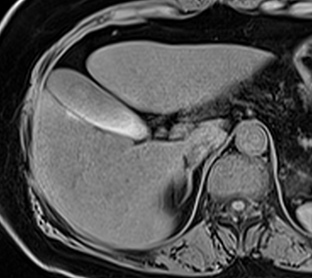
MRI of the liver with an extracellular gadolinium agent, four matched axial images.
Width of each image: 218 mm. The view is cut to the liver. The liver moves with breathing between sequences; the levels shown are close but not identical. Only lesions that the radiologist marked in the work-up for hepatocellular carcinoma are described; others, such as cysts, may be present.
Image 1 of 4: Pre-contrast T1 with fat suppression.
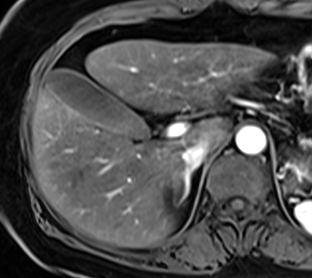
Image 2 of 4: Fat-suppressed T1, arterial phase.
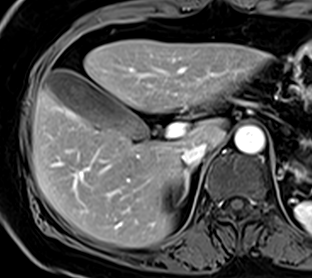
Image 3 of 4: Portal venous phase T1 with fat suppression.
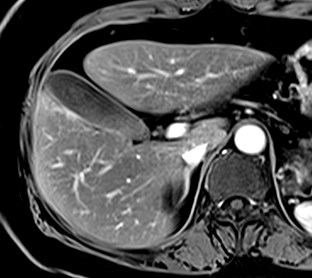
Image 4 of 4: Fat-suppressed T1, delayed phase.
Summary: No HCC was found on this exam. No cirrhosis was recorded.